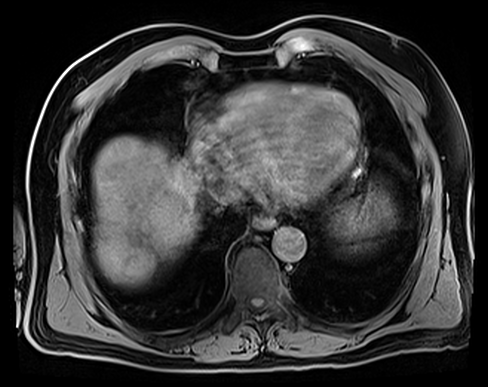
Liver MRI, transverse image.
Unenhanced T1 fat-sat.
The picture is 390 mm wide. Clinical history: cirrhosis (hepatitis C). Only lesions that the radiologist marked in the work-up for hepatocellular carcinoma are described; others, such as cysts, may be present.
Reading: A 7.0 cm segment 8 mass is seen. It is about isointense to the liver on pre-contrast T1. It is cut away from its widest part here.
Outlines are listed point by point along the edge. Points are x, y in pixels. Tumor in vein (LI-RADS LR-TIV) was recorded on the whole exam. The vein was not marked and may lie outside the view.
Outline of the mass: (122, 144) (147, 148) (155, 159) (158, 171) (156, 186) (152, 193) (143, 199) (128, 198) (118, 186) (102, 175) (101, 163) (104, 157) (113, 148).
Conclusion: Recorded diagnosis: HCC.